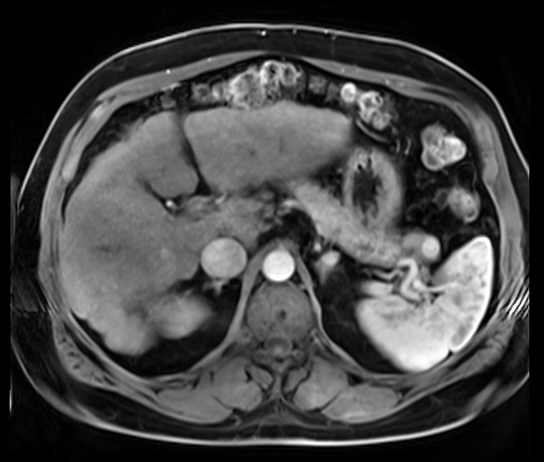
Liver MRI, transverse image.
T1 fat-sat after contrast, arterial phase.
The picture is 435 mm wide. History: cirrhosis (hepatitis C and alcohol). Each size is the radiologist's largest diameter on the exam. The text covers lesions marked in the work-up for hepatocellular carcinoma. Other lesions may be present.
- Findings: A 32 mm segment 6 lesion is seen. It is hyperenhancing in the arterial phase. It is cut away from its widest part here.
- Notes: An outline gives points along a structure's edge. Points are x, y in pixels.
- Position: Outline of the lesion: 159,250 167,250 171,252 176,259 175,270 168,276 162,276 153,262 154,255.
- Impression: Reading of the full exam: LI-RADS LR-5. HCC by imaging criteria.